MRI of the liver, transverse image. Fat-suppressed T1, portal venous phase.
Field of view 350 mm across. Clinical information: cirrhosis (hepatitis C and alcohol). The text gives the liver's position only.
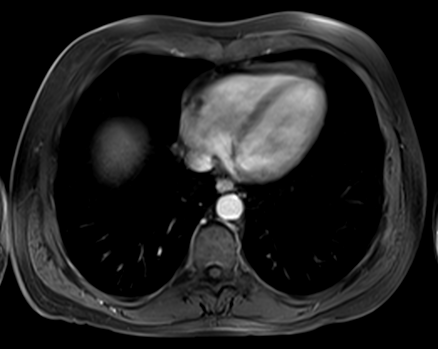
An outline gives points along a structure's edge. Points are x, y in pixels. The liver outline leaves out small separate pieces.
Liver outline: 116,126 130,126 137,134 138,145 136,154 131,162 120,170 111,172 102,161 101,148 102,140 106,134.